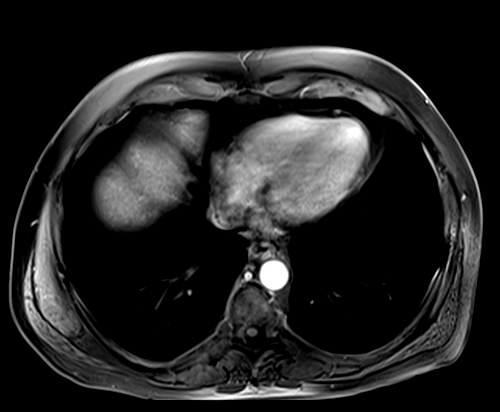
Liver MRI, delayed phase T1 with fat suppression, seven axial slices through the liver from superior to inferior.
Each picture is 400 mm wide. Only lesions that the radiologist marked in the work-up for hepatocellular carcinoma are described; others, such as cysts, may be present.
Image 1 of 7
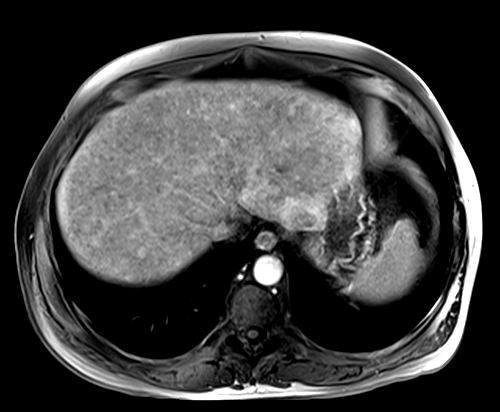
Image 2 of 7: A 28 mm segment II lesion is darker than the liver in the delayed phase (washout) and is bordered by an enhancing capsule.
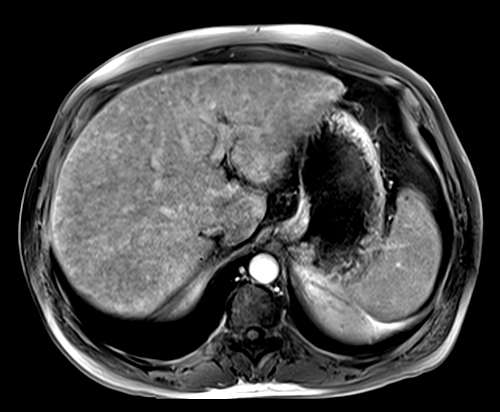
Image 3 of 7
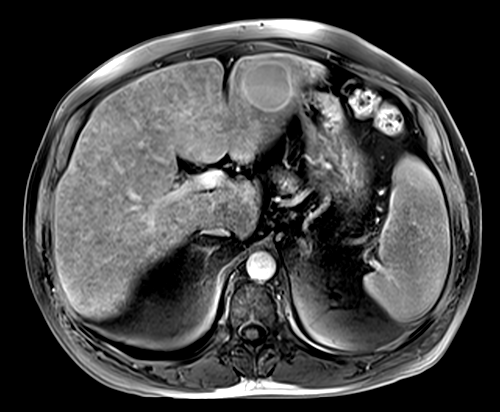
Image 4 of 7: A 42 mm lesion in segment III is about isointense to the liver in the delayed phase and is bordered by an enhancing capsule.
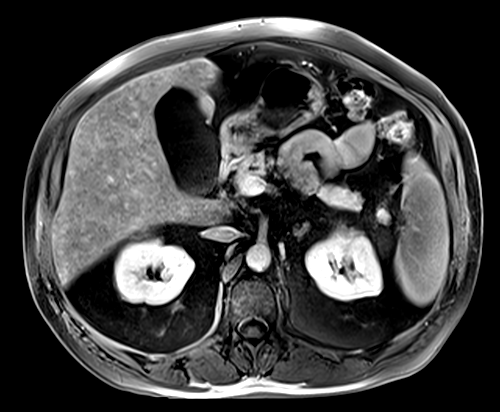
Image 5 of 7
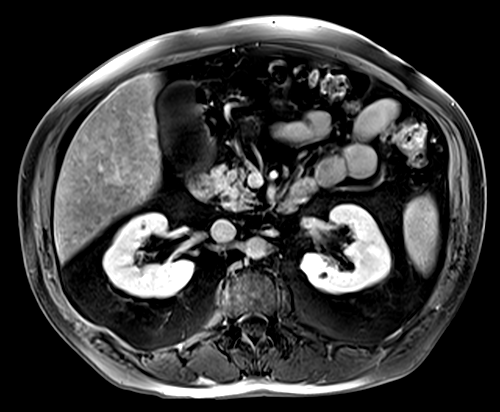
Image 6 of 7
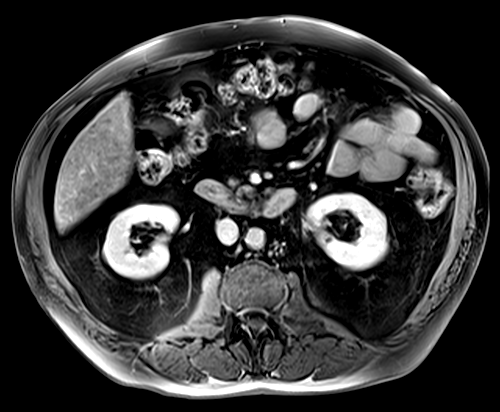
Image 7 of 7
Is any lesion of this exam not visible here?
The lesion of 17 mm in segment VIII has no correlate in the delayed phase.
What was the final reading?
Marked on the whole exam (three): lesion of 28 mm in segment II, LR-5, HCC by imaging; 17 mm segment VIII lesion, LR-3, presumed dysplastic nodule; 42 mm lesion in segment III, LR-5, HCC by imaging. Multiple tumors, beyond early stage by the Barcelona criteria. The liver is cirrhotic. Background liver as recorded for the exam: mild cirrhotic distortion.